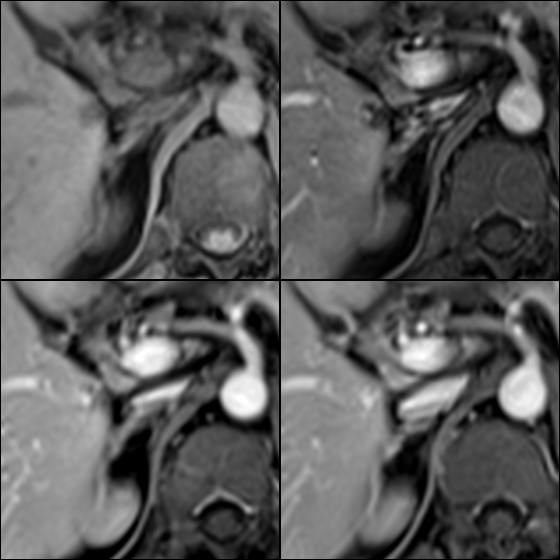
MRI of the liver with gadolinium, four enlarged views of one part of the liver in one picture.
Tiles from left to right. Upper row: pre-contrast T1; arterial phase. Lower row: portal venous phase; delayed phase.
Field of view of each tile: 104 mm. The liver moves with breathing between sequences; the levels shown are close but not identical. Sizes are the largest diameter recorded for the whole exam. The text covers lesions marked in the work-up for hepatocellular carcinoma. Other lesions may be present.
FINDINGS: This image shows a 14 mm segment V nodule. It has low signal on pre-contrast T1. It is darker than the liver in the arterial phase. It is darker than the liver in the portal venous phase and shows no capsule. It remains hyperintense to the liver in the delayed phase without washout.
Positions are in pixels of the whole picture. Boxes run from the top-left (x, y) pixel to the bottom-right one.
Position of the nodule on the pre-contrast T1 tile: (80, 101) to (103, 128).
Conclusion: 14 mm nodule in segment V. LI-RADS category LR-2 (probably benign). Final label: hemangioma.